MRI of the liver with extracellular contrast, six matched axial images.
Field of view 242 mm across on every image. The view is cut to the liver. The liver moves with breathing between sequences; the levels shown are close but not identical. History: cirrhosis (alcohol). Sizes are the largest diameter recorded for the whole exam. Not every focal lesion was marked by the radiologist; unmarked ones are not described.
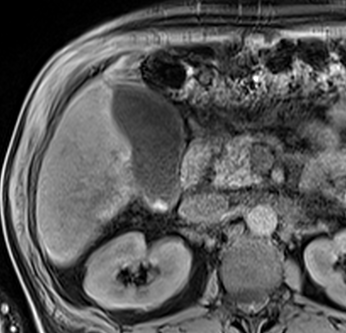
Image 1: Fat-suppressed T1 before contrast.
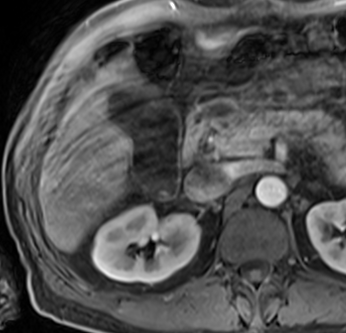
Image 2: Arterial phase T1 with fat suppression.
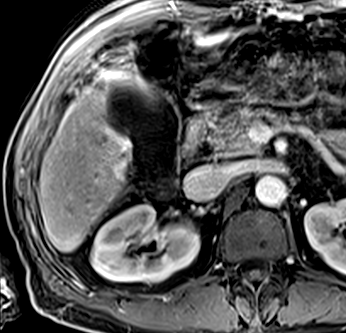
Image 3: Fat-suppressed T1, portal venous phase.
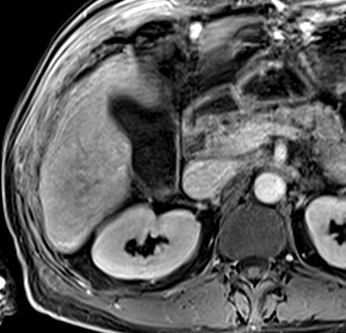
Image 4: T1 fat-sat after contrast, delayed phase.
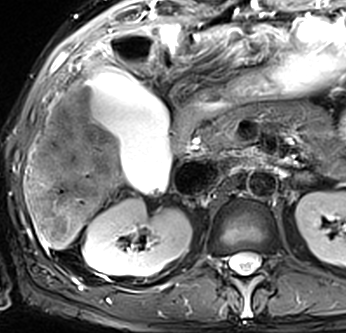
Image 5: T2 with fat suppression.
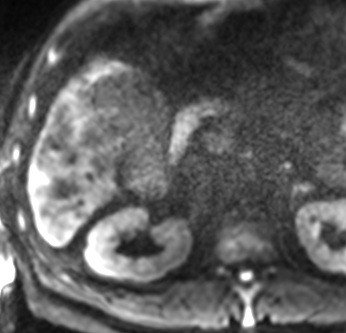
Image 6: Diffusion-weighted, high b-value (b = 800).
Summary: No hepatocellular carcinoma was diagnosed in this patient.